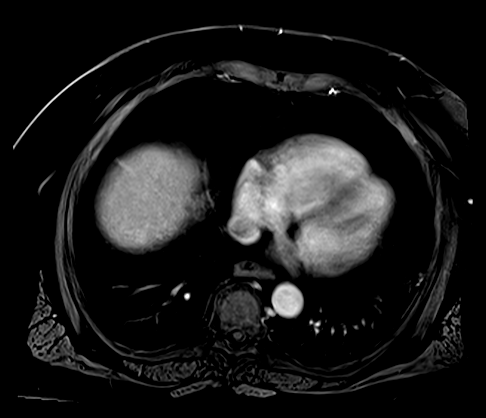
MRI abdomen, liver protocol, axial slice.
Portal venous phase T1 with fat suppression.
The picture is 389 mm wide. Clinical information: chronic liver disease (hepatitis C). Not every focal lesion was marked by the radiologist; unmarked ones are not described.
Conclusion: No HCC was found on this exam.
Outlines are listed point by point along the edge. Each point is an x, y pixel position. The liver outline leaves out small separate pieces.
Liver outline: 145,142 166,142 168,144 175,144 202,161 208,169 211,177 211,193 209,195 208,205 202,214 177,236 160,247 136,253 127,253 109,242 99,229 96,218 96,202 102,182 114,162 127,150.